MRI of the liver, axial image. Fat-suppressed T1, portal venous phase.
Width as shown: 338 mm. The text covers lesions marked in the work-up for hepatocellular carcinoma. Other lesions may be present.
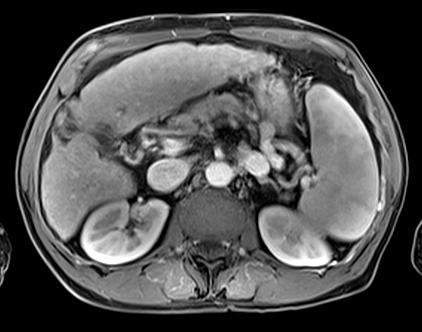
Reading: 29 mm lesion in segment 5. It has nearly the same signal as the liver in the portal venous phase. An enhancing capsule in the portal venous phase was recorded for this lesion. Washout in the portal venous phase was recorded for this lesion and is subtle at most on this image.
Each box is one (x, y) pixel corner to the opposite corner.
Bounding box of the lesion: (66, 138) to (96, 165).
Conclusion: On the whole exam it was read as LR-5 (definitely HCC). Biopsy: well differentiated hepatocellular carcinoma.